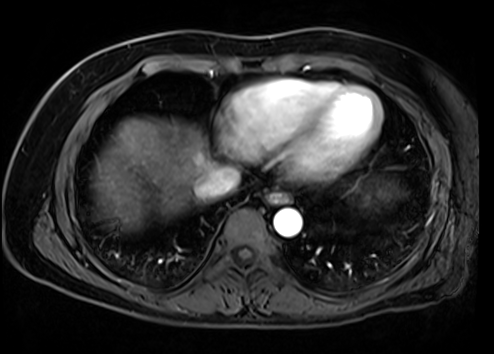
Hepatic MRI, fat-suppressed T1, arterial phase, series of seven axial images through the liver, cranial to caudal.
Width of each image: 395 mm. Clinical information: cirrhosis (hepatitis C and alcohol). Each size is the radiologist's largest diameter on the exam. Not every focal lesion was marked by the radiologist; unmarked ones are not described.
Image 1 of 7: A 12 mm segment IV nodule is hyperenhancing in the arterial phase.
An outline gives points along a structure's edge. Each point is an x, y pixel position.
Outline of the nodule in segment IV: 195,153 201,153 204,156 204,160 200,165 197,165 194,161.
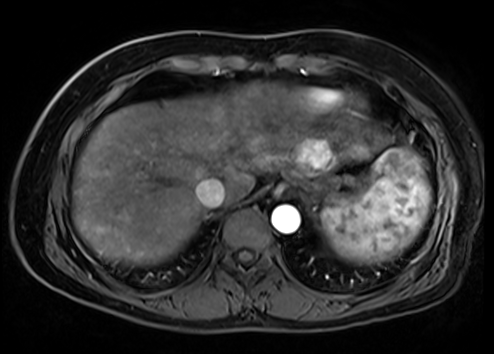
Image 2 of 7: A 37 mm mass in segment II enhances more than the liver in the arterial phase. The outline of the mass in segment II runs through 309,138 325,140 331,149 335,157 335,163 329,171 315,175 308,175 297,168 292,155 293,148 299,142.
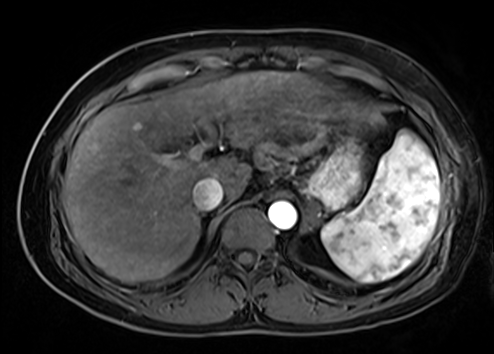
Image 3 of 7: A nodule of 9 mm in segment VIII shows arterial phase hyperenhancement. The outline of the nodule in segment VIII runs through 136,122 141,124 140,130 133,129 133,125.
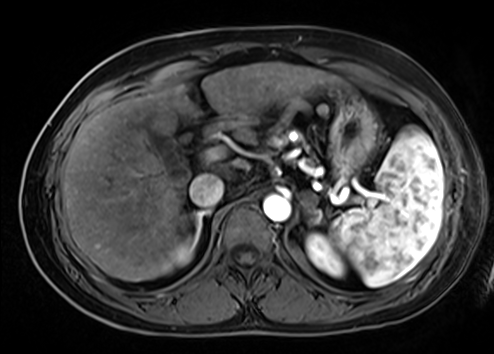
Image 4 of 7: A 6 mm segment VI nodule shows arterial phase hyperenhancement. The outline of the nodule in segment VI runs through 95,244 100,244 100,248 97,249.
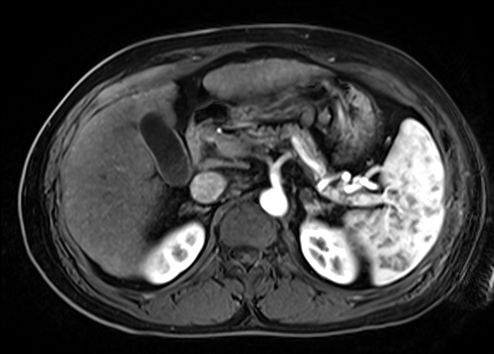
Image 5 of 7
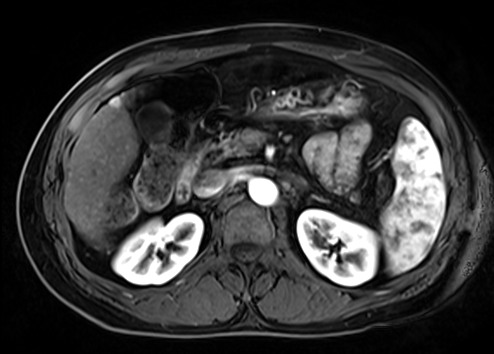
Image 6 of 7: A nodule of 12 mm in segment V shows arterial phase hyperenhancement. Outline of the nodule in segment V: 115,97 118,97 121,102 119,107 115,107 109,104 110,100.
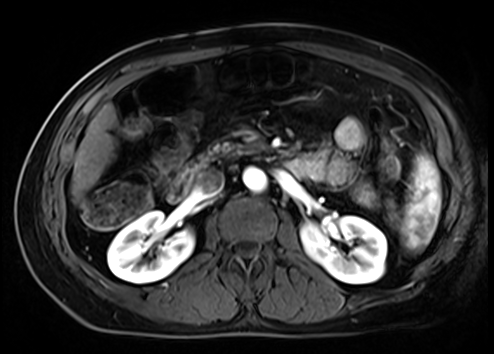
Image 7 of 7
{"impression": "Five lesions marked on this exam: 12 mm segment IV nodule, LR-4, presumed dysplastic nodule; 9 mm segment VIII nodule, LR-4, presumed dysplastic nodule; nodule of 6 mm in segment VI, LR-4, presumed dysplastic nodule; 12 mm nodule in segment V, LR-5, HCC by imaging; 37 mm segment II mass, LR-5, HCC by imaging. Multiple tumors, beyond early stage by the Barcelona criteria. Background liver as recorded for the exam: mild cirrhotic distortion and varices as a sign of portal hypertension."}